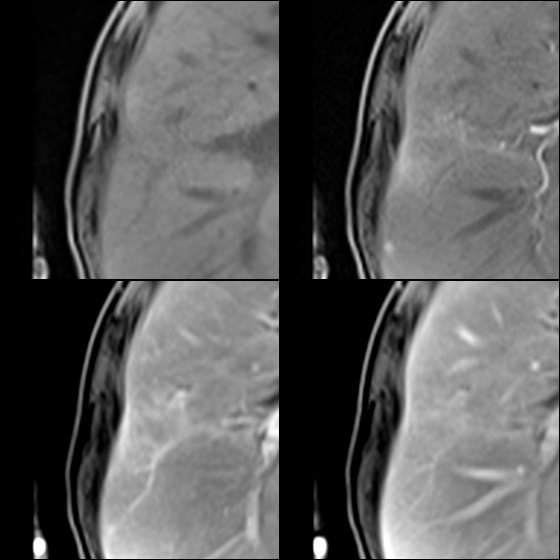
Liver MRI with extracellular contrast, a panel of four enlarged axial views of the same region.
Tiles from left to right. Upper row: pre-contrast T1; arterial phase. Lower row: portal venous phase; delayed phase.
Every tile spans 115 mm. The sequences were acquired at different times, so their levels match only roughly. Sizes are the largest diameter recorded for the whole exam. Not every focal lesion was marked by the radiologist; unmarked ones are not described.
{"impression": "No HCC was found on this exam. Background: cirrhosis."}